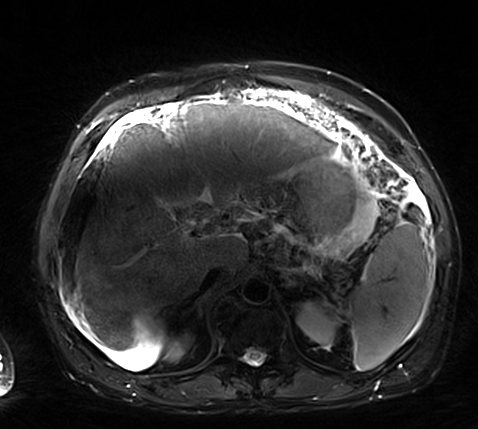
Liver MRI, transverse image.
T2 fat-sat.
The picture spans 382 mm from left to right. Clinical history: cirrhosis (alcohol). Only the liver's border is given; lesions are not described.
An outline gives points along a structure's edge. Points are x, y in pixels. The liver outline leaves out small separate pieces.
The liver's border passes through (203, 106) (252, 109) (283, 116) (321, 134) (328, 141) (328, 149) (307, 160) (272, 169) (251, 179) (225, 186) (209, 176) (204, 176) (195, 188) (188, 193) (176, 193) (168, 196) (166, 207) (173, 220) (172, 232) (178, 239) (202, 244) (216, 241) (239, 241) (244, 249) (244, 255) (239, 260) (221, 260) (213, 265) (206, 266) (200, 272) (194, 286) (177, 297) (156, 299) (140, 304) (133, 312) (131, 319) (131, 341) (116, 343) (106, 338) (93, 324) (82, 280) (87, 225) (96, 204) (99, 190) (107, 177) (115, 153) (126, 134) (138, 127) (153, 127) (168, 136) (175, 137) (190, 113) (195, 108).